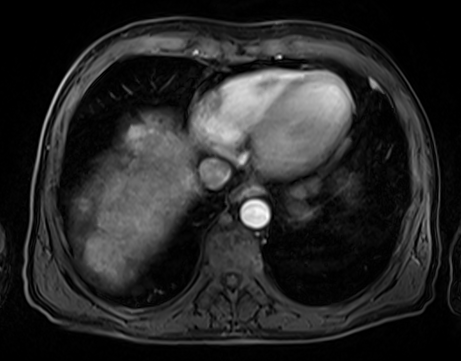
MRI of the liver, T1 fat-sat after contrast, arterial phase, series of seven axial images through the liver, cranial to caudal.
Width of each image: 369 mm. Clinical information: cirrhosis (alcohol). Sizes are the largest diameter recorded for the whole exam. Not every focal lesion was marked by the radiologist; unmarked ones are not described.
Image 1 of 7
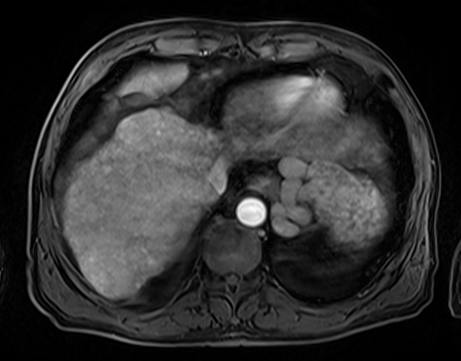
Image 2 of 7
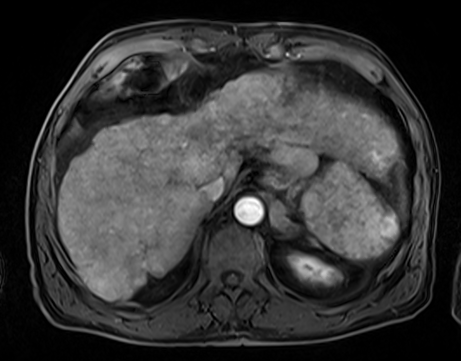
Image 3 of 7
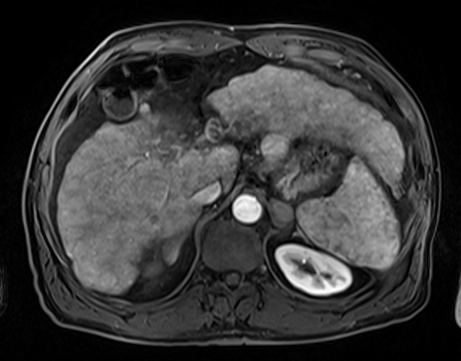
Image 4 of 7: A 16 mm lesion in segment VII is brighter than the liver in the arterial phase.
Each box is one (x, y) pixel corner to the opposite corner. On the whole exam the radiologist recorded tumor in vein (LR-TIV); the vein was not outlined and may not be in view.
Bounding box of the lesion in segment VII: (101, 272) to (117, 290).
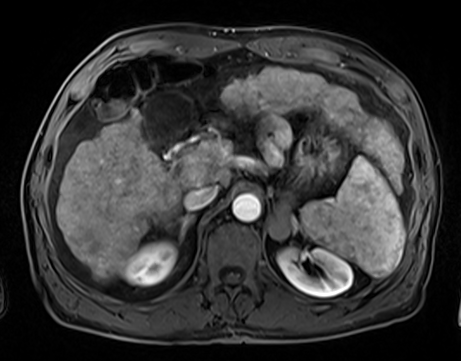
Image 5 of 7
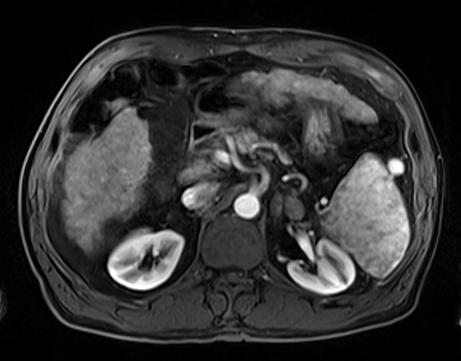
Image 6 of 7
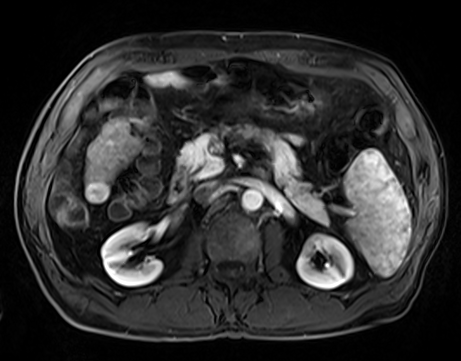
Image 7 of 7: A 23 mm segment VI lesion is hyperenhancing in the arterial phase. Position of the lesion in segment VI: (85, 183) to (110, 203).
Conclusion: Marked on the whole exam (two): lesion of 23 mm in segment VI, recorded as HCC; 16 mm lesion in segment VII, LR-3, presumed dysplastic nodule. Recorded pattern: single tumor; Barcelona criteria: early stage. Background liver as recorded for the exam: extensive cirrhotic distortion and varices as a sign of portal hypertension.